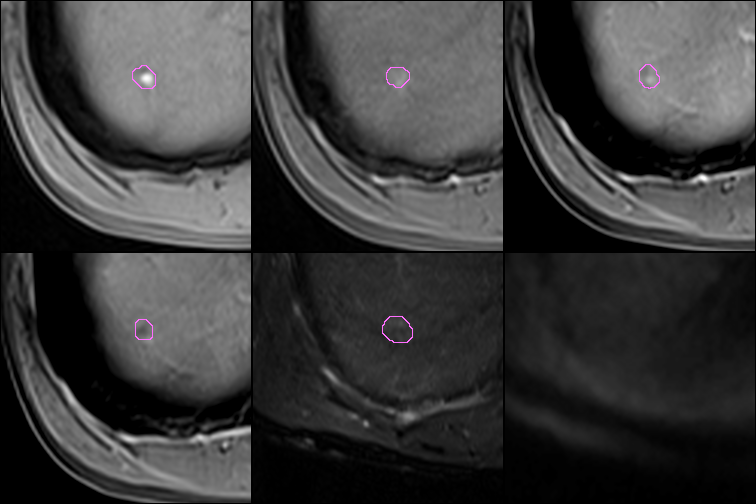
Liver MRI with extracellular contrast, a panel of six enlarged axial views of the same region.
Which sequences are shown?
Top row, left to right: pre-contrast T1; arterial phase; portal venous phase. Bottom row: delayed phase; fat-suppressed T2; high-b DWI.
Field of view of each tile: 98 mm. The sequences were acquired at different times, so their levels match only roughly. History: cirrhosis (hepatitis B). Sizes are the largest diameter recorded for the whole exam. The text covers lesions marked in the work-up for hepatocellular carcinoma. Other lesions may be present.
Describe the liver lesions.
There is a 10 mm segment 7 observation. It has high signal on pre-contrast T1. It is brighter than the liver in the arterial phase. It has nearly the same signal as the liver in the portal venous phase and shows no capsule. It shows washout in the delayed phase. It can be seen on T2. It cannot be told from the liver on high b-value diffusion.
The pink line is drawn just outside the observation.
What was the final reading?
10 mm segment 7 observation. Further features on the exam: blood products in the lesion. LI-RADS category LR-5 (definitely HCC). HCC by imaging criteria.